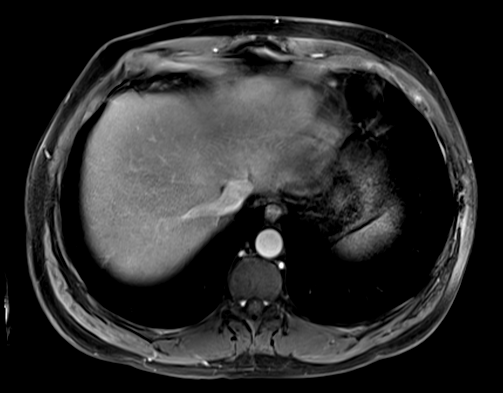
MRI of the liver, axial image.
Fat-suppressed T1, portal venous phase.
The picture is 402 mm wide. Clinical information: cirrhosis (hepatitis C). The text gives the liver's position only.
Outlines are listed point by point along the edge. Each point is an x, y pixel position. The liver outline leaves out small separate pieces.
The outline of the liver runs through 248,79 272,80 281,84 302,86 319,92 321,94 321,99 317,107 317,117 331,132 331,141 329,146 315,164 308,170 283,184 264,190 255,190 257,183 254,180 248,180 240,177 228,180 216,197 206,199 177,214 178,218 181,220 209,219 217,216 226,216 226,221 219,228 204,238 184,260 155,283 148,286 142,286 123,279 104,265 100,260 91,244 86,229 85,160 92,135 106,112 116,100 123,95 193,95 200,92 223,89.